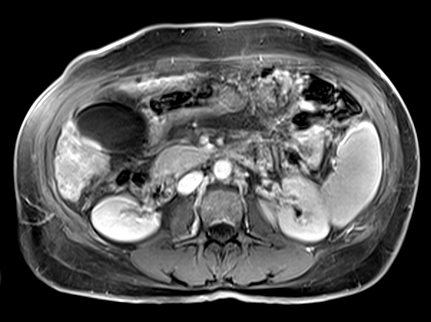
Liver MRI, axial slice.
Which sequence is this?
Delayed phase T1 with fat suppression.
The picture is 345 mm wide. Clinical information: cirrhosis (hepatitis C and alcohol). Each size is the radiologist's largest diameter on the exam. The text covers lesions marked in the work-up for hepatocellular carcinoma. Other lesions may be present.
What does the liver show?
This image shows an 18 mm segment 6 lesion. It washes out in the delayed phase. This slice passes off its center.
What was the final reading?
Reading of the full exam: LR-5, definitely HCC. HCC by imaging criteria.